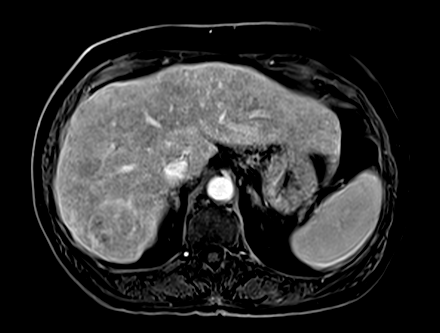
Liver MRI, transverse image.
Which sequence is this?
Delayed phase T1 with fat suppression.
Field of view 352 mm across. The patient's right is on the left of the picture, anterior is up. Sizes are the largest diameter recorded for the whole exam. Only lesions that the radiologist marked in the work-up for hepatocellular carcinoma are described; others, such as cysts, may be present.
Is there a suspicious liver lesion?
A 3.0 cm segment VII mass is seen. It is darker than the liver in the delayed phase (washout). The radiologist also recorded an enhancing capsule in the delayed phase.